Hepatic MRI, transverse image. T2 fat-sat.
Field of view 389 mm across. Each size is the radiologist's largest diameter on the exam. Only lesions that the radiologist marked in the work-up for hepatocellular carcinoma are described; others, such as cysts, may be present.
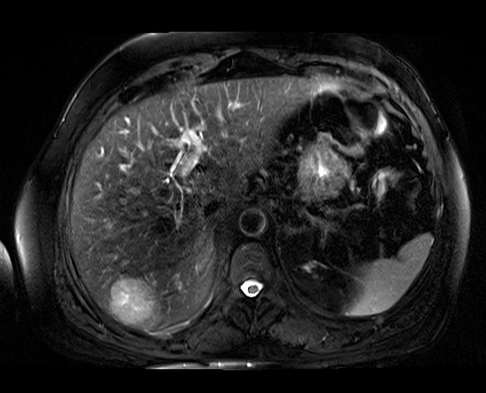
There is a lesion of 50 mm in segments VI and VII. It is brighter than the liver on T2.
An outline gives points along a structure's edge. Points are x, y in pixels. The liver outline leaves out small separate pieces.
The outline of the lesion runs through 124,278 140,280 153,293 154,305 152,313 135,323 122,321 110,311 112,286 116,280. On the whole exam it was read as LI-RADS LR-5. HCC by imaging criteria.
Liver outline: 267,79 303,79 314,81 316,83 302,98 298,105 278,123 262,153 261,158 248,172 242,196 237,203 233,206 227,206 214,197 211,197 206,202 203,208 203,214 206,221 209,223 209,228 214,234 214,271 211,275 207,292 201,302 188,315 162,326 136,326 109,313 96,299 96,296 85,277 79,252 76,247 74,234 75,188 82,161 89,148 109,123 111,123 120,114 128,108 152,97 217,86 219,84.